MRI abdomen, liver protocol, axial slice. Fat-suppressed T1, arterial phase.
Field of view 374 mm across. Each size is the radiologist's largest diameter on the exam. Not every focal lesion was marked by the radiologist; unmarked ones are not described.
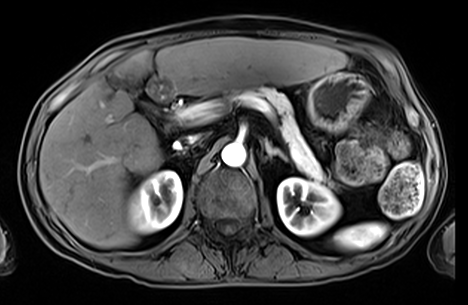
Reading: There is a 26 mm segment III observation. It is darker than the liver in the arterial phase. The radiologist also recorded arterial phase hyperenhancement, which is hard to see on this image.
Impression: Reading of the full exam: LI-RADS LR-5. Biopsy: poorly differentiated hepatocellular carcinoma.